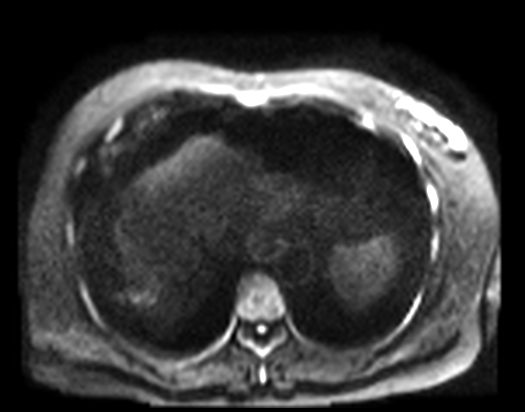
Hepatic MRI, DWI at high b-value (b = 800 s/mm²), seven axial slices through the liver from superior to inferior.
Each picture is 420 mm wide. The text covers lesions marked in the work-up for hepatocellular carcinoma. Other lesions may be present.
1.
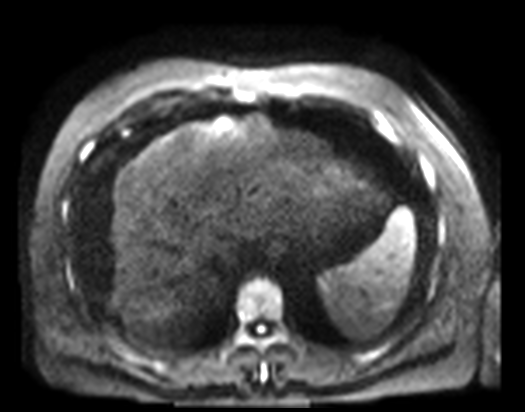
2.
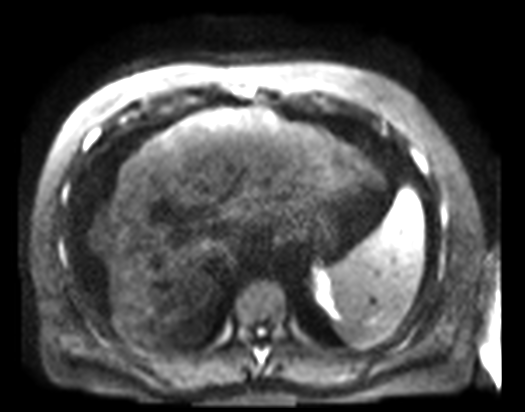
3.
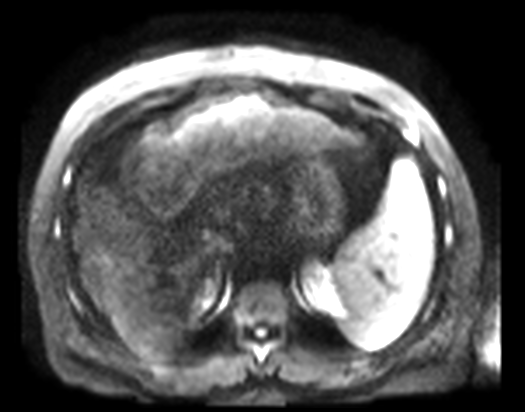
4.
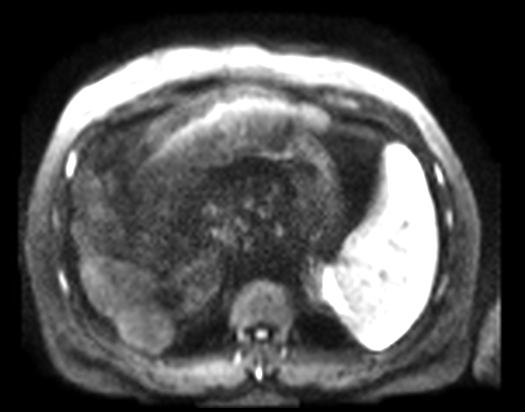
5.
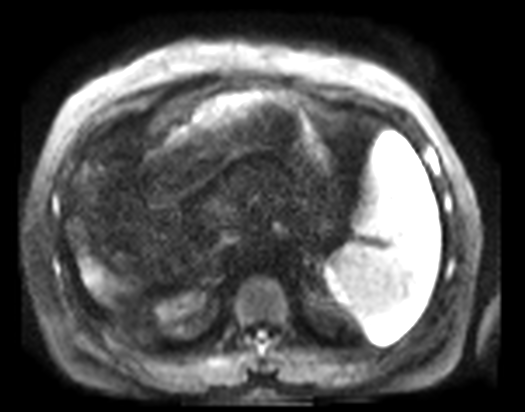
6.
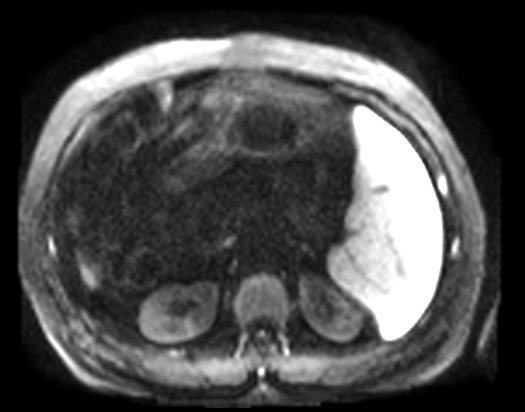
7.
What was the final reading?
No hepatocellular carcinoma was diagnosed in this patient. Known cirrhosis.